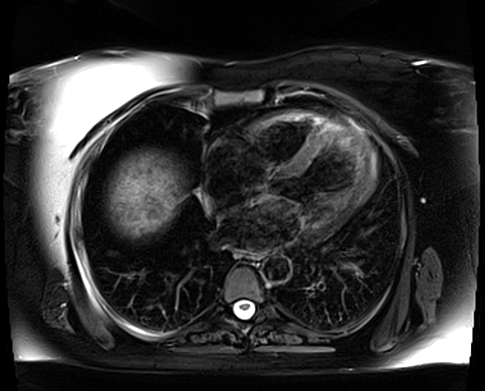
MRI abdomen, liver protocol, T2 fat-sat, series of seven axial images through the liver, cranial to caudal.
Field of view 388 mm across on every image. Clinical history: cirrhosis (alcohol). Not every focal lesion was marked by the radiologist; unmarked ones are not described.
Image 1 of 7
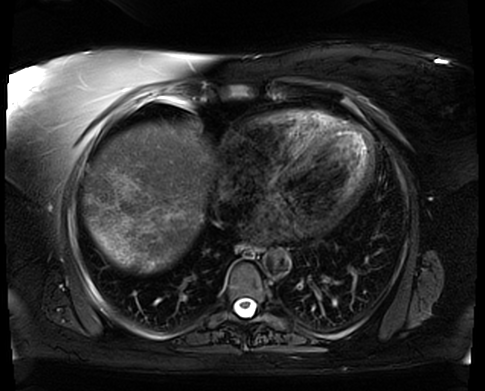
Image 2 of 7
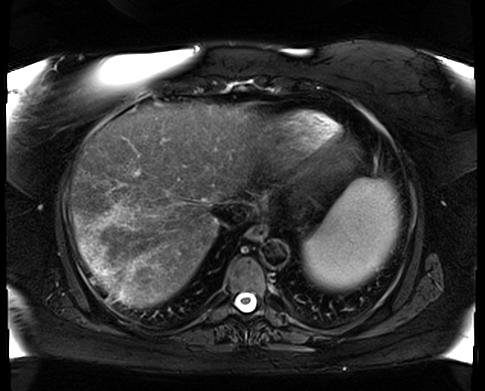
Image 3 of 7
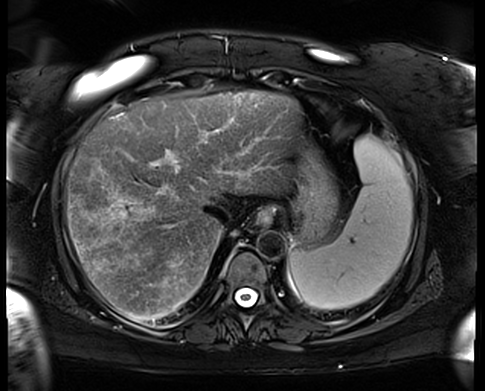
Image 4 of 7
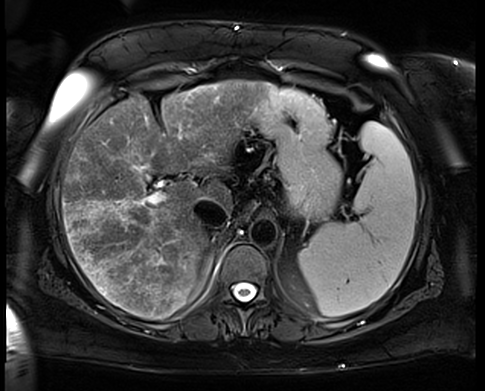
Image 5 of 7
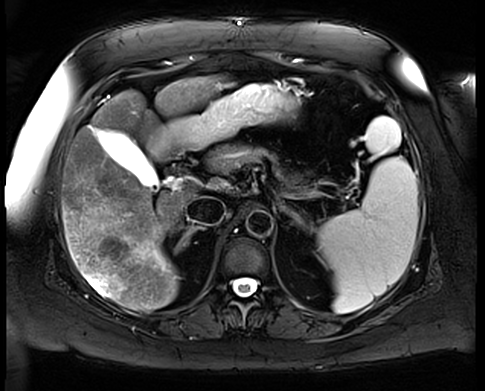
Image 6 of 7
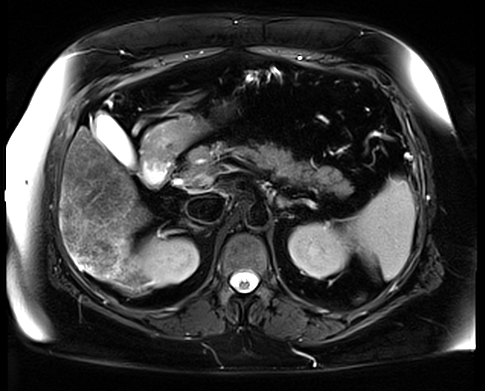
Image 7 of 7
Conclusion: No HCC was found on this exam.